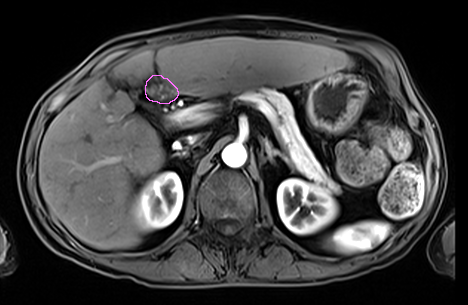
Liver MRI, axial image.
Fat-suppressed T1, arterial phase.
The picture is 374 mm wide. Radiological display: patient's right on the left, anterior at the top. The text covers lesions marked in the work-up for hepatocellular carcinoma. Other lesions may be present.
FINDINGS: 2.6 cm observation in segment III. It is darker than the liver in the arterial phase. It is cut away from its widest part here. The radiologist also recorded arterial phase hyperenhancement, which is hard to see on this image.
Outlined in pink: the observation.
Impression: On the whole exam it was read as LI-RADS category LR-5 (definitely HCC). Tissue diagnosis: poorly differentiated HCC.